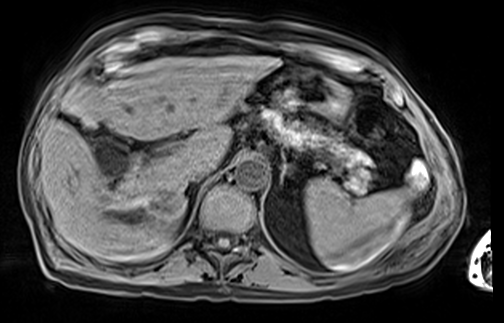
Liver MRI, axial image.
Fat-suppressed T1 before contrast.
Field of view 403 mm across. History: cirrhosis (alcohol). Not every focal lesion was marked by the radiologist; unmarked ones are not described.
Findings: There is a 35 mm segment 7 lesion. It is hypointense on pre-contrast T1. It is cut away from its widest part here.
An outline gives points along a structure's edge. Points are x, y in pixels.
The outline of the lesion runs through 166,191 177,193 182,204 182,211 179,217 174,217 168,225 156,220 150,197 153,194 163,194.